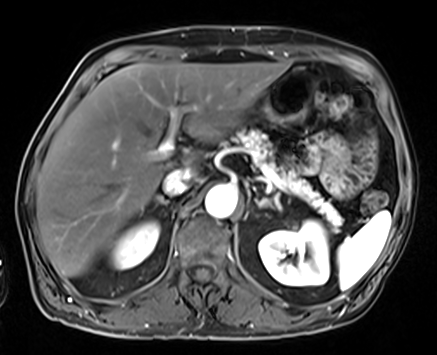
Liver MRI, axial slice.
T1 fat-sat after contrast, arterial phase.
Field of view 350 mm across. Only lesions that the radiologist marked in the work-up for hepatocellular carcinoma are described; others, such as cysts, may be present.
- Impression: No HCC was found on this exam. Chronic liver disease without cirrhosis.
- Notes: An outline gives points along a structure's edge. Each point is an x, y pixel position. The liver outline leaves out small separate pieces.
Liver outline: (283, 64) (287, 65) (261, 89) (226, 130) (215, 139) (199, 138) (190, 132) (188, 124) (196, 110) (190, 100) (179, 99) (172, 101) (162, 117) (155, 143) (147, 155) (149, 158) (157, 161) (162, 166) (162, 170) (145, 199) (109, 235) (99, 247) (90, 262) (82, 270) (70, 272) (62, 270) (59, 267) (52, 255) (45, 234) (42, 192) (43, 178) (47, 162) (58, 137) (71, 118) (110, 78) (122, 71) (135, 67) (257, 67).